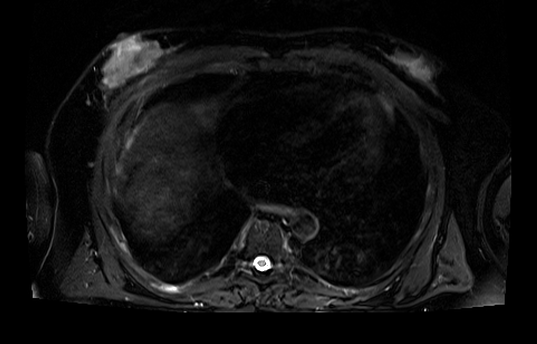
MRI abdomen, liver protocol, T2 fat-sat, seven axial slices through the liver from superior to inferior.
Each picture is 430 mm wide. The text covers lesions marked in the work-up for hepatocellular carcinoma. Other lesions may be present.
Image 1 of 7
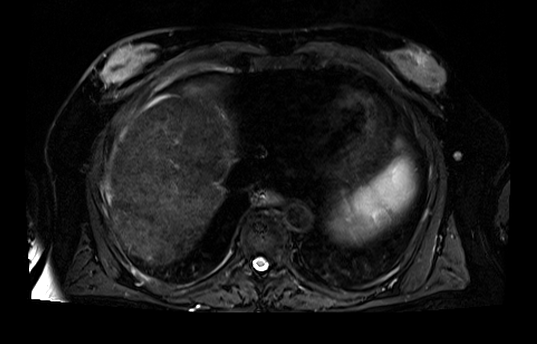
Image 2 of 7
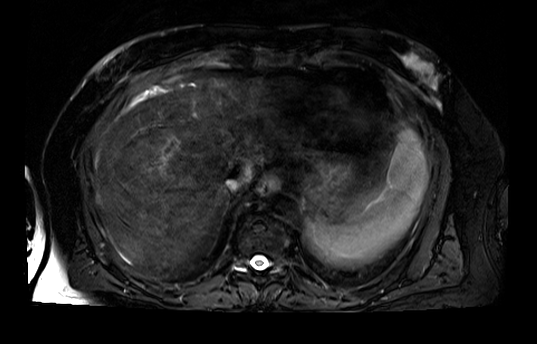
Image 3 of 7
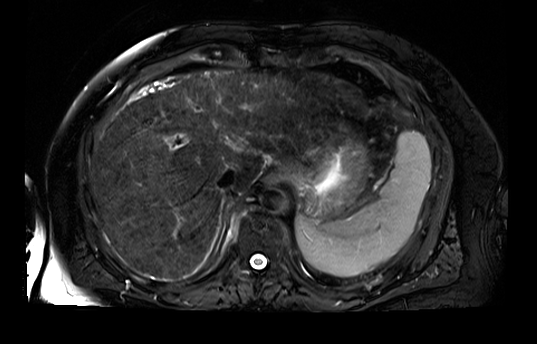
Image 4 of 7
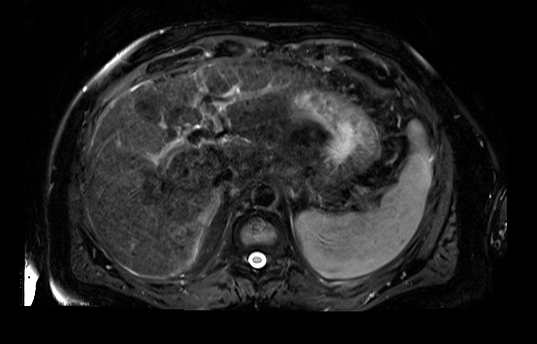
Image 5 of 7
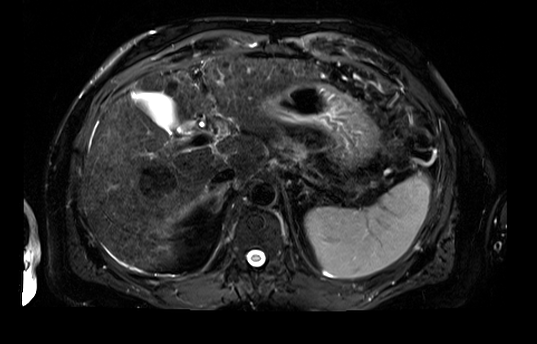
Image 6 of 7: A 34 mm segment 5 mass has low signal on T2.
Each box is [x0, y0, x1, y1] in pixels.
Position of the mass: [139, 165, 176, 198].
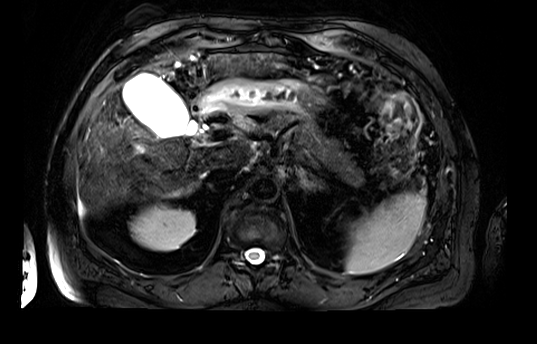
Image 7 of 7
{"impression": "Marked on the whole exam (one): mass of 34 mm in segment 5, LR-5, biopsy-proven HCC. Recorded pattern: single tumor; Barcelona criteria: early stage. Known cirrhosis. The radiologist recorded moderate cirrhotic distortion."}